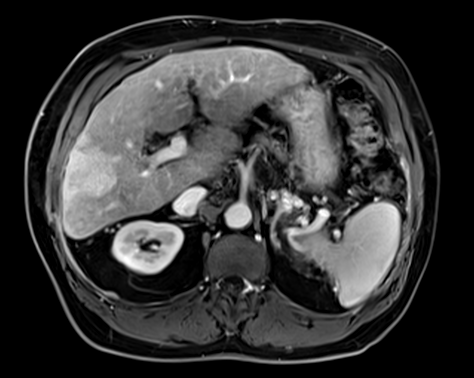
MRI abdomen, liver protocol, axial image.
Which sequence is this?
T1 fat-sat after contrast, portal venous phase.
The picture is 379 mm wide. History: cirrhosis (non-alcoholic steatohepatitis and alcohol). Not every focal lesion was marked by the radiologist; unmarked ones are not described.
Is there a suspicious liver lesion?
This image shows a mass of 63 mm in segments 5, 6, 7 and 8. It stays brighter than the liver in the portal venous phase (no washout) and has no enhancing capsule.
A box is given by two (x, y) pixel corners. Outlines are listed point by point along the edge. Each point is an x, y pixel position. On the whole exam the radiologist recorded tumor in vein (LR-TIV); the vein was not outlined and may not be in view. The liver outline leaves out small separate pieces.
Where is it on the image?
The outline of the mass runs through (83, 133) (95, 142) (101, 153) (111, 156) (116, 182) (110, 193) (94, 198) (90, 196) (77, 198) (65, 208) (62, 204) (62, 190) (69, 169) (69, 156).
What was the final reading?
Biopsy: hepatocellular carcinoma.
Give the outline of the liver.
The liver lies within (65, 52)-(306, 236).